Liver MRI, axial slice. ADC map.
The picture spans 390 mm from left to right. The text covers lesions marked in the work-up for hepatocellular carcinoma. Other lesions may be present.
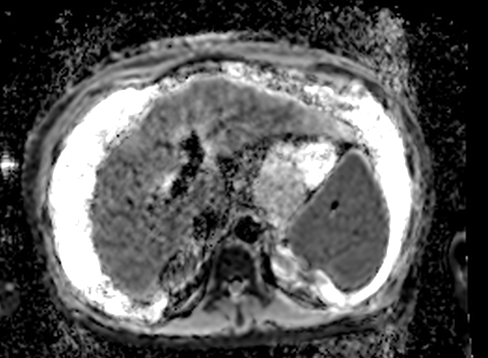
1.5 cm segment 6 observation. It is visible on the ADC map.
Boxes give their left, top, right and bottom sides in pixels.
The observation lies within left=113, top=221, right=127, bottom=235. On the whole exam it was read as LI-RADS LR-5. Diagnosed as hepatocellular carcinoma on imaging.